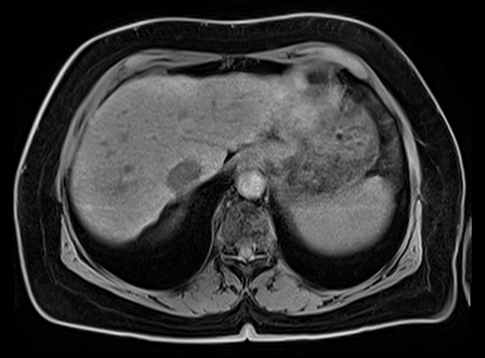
MRI of the liver, transverse image.
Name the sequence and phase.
Fat-suppressed T1 before contrast.
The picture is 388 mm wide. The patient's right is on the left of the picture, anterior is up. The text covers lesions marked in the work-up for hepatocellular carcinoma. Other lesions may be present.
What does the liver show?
A 1.6 cm lesion in segment 4 is seen. It is slightly brighter than the liver on pre-contrast T1. This slice passes off its center.
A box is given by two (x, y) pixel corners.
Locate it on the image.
Position of the lesion: (182, 120)-(195, 128).